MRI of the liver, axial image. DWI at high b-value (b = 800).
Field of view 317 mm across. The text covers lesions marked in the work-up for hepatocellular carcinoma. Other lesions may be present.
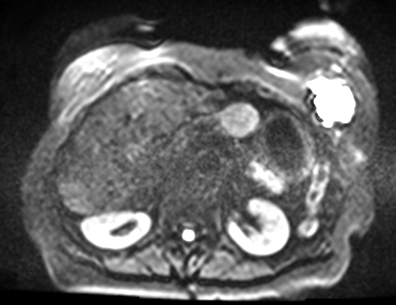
Reading: This image shows a 32 mm lesion in the liver. It is much brighter than the liver on high b-value diffusion.
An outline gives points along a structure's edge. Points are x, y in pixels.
Outline of the lesion: (236, 103) (249, 104) (258, 113) (258, 122) (256, 124) (256, 128) (246, 136) (231, 134) (223, 126) (221, 121) (221, 113) (226, 108).
Impression: On the whole exam it was read as LI-RADS LR-5. Biopsy showed moderately differentiated hepatocellular carcinoma.